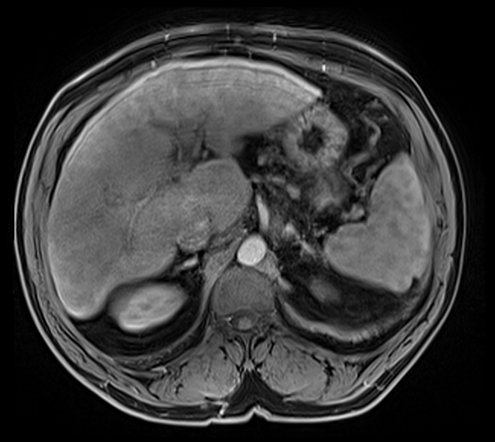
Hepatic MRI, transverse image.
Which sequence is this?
T1 fat-sat after contrast, arterial phase.
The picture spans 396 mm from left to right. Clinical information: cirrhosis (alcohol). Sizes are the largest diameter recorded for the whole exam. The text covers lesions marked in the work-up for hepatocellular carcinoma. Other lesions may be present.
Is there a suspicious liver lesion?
No HCC was found on this exam.